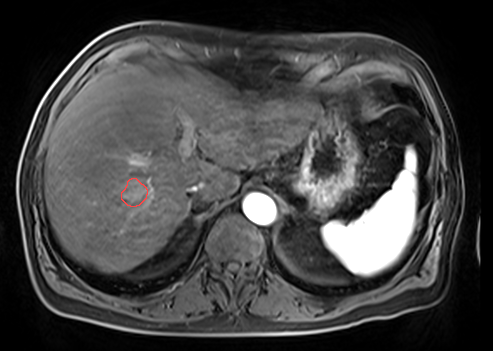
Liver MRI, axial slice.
Fat-suppressed T1, arterial phase.
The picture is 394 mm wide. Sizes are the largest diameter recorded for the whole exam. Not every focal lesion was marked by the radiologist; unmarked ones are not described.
Findings: 30 mm segment 7 observation. It is hyperenhancing in the arterial phase. This slice passes off its center.
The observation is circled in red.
Summary: Reading of the full exam: LI-RADS LR-5. Biopsy: poorly differentiated hepatocellular carcinoma.